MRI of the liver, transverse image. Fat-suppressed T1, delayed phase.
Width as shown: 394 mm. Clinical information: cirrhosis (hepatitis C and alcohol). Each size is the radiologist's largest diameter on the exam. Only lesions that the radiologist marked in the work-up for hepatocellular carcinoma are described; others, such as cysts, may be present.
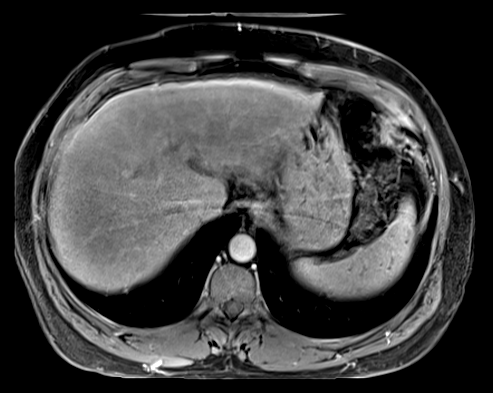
Description: A nodule in segment VIII is seen. It shows subtle washout in the delayed phase. An enhancing capsule in the delayed phase was recorded for this lesion.
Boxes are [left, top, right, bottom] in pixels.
The nodule lies within [94, 157, 122, 188].